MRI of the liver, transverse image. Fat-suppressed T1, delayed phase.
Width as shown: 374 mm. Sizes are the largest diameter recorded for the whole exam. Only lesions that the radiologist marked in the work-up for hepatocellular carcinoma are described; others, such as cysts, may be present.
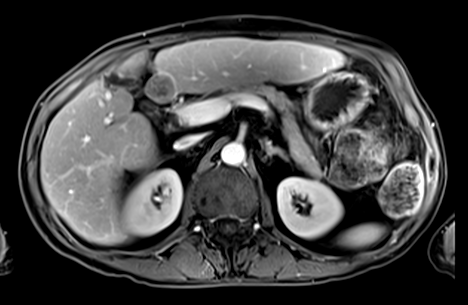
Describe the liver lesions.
This image shows a 2.6 cm segment III lesion. It is darker than the liver in the delayed phase (washout). The radiologist also recorded an enhancing capsule in the delayed phase.
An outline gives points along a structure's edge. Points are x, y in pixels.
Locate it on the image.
Outline of the lesion: 155,74 166,74 171,77 177,89 177,94 172,101 160,103 152,98 146,91 146,84 148,80.
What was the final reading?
With all sequences, the radiologist's category is LI-RADS LR-5. Tissue diagnosis: poorly differentiated HCC.